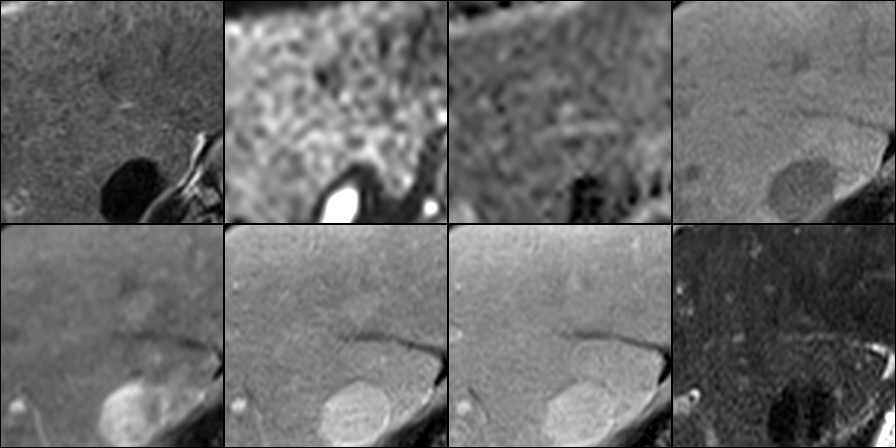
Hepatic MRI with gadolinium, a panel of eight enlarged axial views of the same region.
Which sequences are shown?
Tiles from left to right. Upper row: fat-suppressed T2; high-b DWI; ADC map; pre-contrast T1. Lower row: arterial phase; portal venous phase; delayed phase; T2 HASTE.
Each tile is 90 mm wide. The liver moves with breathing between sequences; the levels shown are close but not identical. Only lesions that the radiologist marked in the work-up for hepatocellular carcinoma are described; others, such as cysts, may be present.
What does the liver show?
A 1.6 cm segment IV lesion is seen. It is slightly brighter than the liver on pre-contrast T1. It is brighter than the liver in the arterial phase. It cannot be told from the liver on T2, on high b-value diffusion, on the ADC map, in the portal venous phase or in the delayed phase. There is no restricted diffusion.
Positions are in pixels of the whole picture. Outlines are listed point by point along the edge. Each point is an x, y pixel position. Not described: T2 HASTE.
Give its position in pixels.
Outline of the lesion on the arterial phase tile: 143,293 152,295 152,307 141,321 127,319 127,307 137,295. On the pre-contrast T1 tile, the outline of the lesion runs through 809,72 819,72 825,81 825,88 804,91 797,84 797,79.
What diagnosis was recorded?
1.6 cm segment IV lesion. LI-RADS category LR-3 (intermediate probability of malignancy). Recorded as a presumed dysplastic nodule; not diagnosed as HCC.